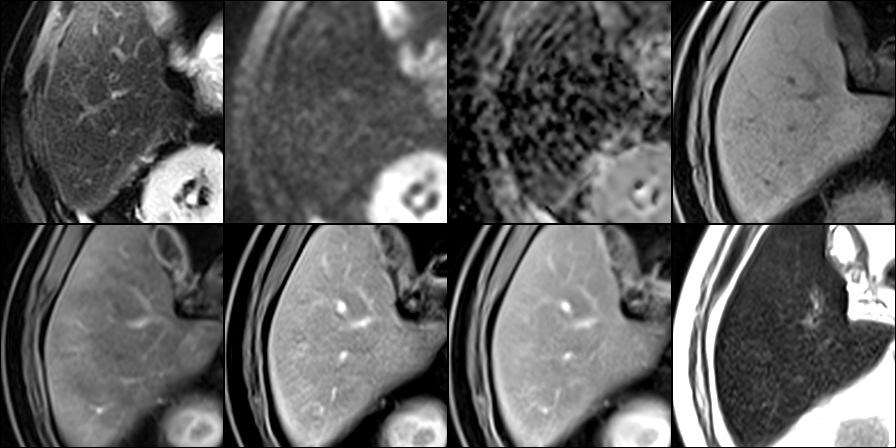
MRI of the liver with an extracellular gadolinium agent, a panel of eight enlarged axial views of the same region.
Top row, left to right: fat-suppressed T2; high-b DWI; ADC map; pre-contrast T1. Bottom row: arterial phase; portal venous phase; delayed phase; T2 HASTE.
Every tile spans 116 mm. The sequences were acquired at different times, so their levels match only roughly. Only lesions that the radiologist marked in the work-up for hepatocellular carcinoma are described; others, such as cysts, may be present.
This patient had no HCC. Background: cirrhosis.